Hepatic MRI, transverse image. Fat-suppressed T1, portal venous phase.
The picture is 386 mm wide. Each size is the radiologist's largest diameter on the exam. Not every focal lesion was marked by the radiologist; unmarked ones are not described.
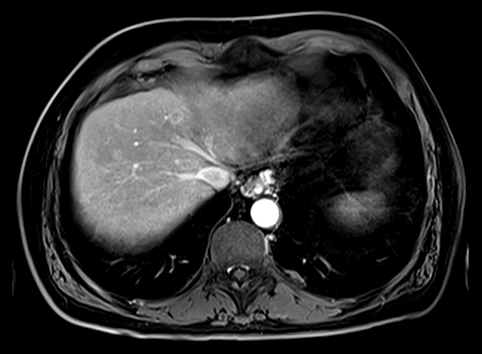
Findings: There is a 9 mm segment 8 nodule. It shows no washout in the portal venous phase and shows no capsule. This image shows a 1.2 cm nodule in segment 4. It is about isointense to the liver in the portal venous phase and has an enhancing capsule. Washout in the portal venous phase was recorded for this lesion and is subtle at most on this image.
Impression: Whole exam. The nodule in segment 8: LR-3, presumed dysplastic nodule. The nodule in segment 4: LR-5, HCC by imaging.